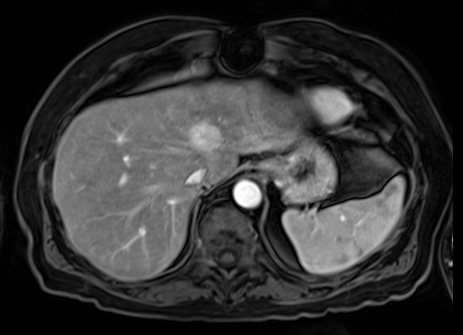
MRI abdomen, liver protocol, transverse image.
T1 fat-sat after contrast, arterial phase.
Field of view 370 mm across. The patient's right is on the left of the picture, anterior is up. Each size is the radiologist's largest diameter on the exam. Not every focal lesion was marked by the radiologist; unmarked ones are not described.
- Findings: Lesion in segments II and IV. It enhances more than the liver in the arterial phase.
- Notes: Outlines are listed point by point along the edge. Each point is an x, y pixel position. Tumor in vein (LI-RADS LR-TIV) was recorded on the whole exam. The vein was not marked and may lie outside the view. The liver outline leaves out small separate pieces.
- Position: The outline of the lesion runs through 204,118 208,118 219,127 223,138 216,150 213,150 211,147 203,153 188,147 191,140 185,131 191,127 192,123.
- Impression: Biopsy showed well differentiated hepatocellular carcinoma.
The liver's border passes through 226,82 246,82 268,92 275,101 281,105 282,110 284,111 284,130 269,141 241,149 238,152 236,161 230,170 201,194 195,204 190,225 179,251 171,264 162,274 154,279 127,280 103,273 92,265 83,254 77,250 72,240 56,218 52,207 52,156 70,121 81,112 93,108 98,103 113,97 157,91 179,90 187,87 221,84.